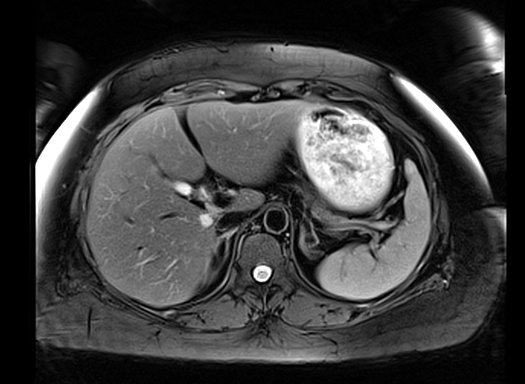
MRI of the liver, axial slice.
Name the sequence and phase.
T2 fat-sat.
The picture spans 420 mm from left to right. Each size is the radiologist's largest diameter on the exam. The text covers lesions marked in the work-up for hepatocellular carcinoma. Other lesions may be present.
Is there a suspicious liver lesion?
There is a 14 mm lesion in segment V. It has high signal on T2.
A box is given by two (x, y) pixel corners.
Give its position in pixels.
The lesion lies within (199, 215)-(211, 226).